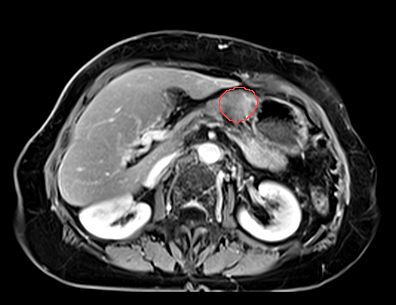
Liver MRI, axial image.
T1 fat-sat after contrast, delayed phase.
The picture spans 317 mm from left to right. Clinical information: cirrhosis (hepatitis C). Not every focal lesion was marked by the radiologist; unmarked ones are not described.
This image shows a lesion of 32 mm in the liver. It can be seen in the delayed phase.
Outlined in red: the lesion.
Reading of the full exam: LI-RADS LR-5. Tissue diagnosis: moderately differentiated HCC.